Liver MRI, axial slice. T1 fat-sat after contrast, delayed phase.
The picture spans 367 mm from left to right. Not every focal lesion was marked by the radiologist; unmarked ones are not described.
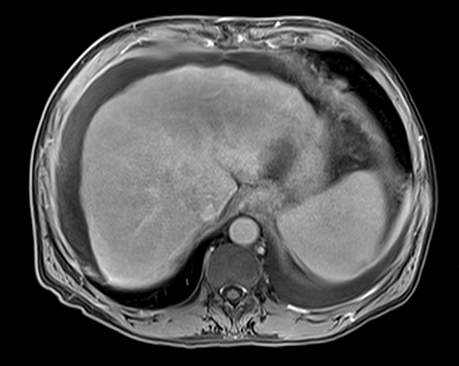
Findings: This image shows a 24 mm nodule in segment 8. It shows subtle washout in the delayed phase. An enhancing capsule in the delayed phase was recorded for this lesion.
Conclusion: On the whole exam it was read as LR-5 (definitely HCC). Biopsy showed hepatocellular carcinoma.